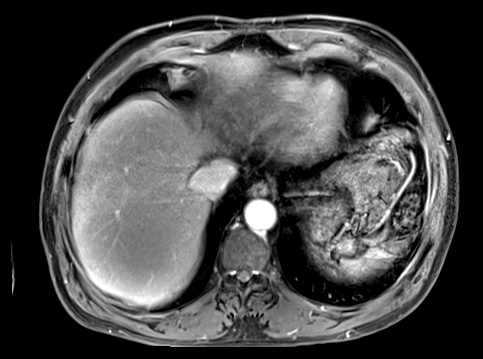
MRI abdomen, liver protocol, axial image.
Fat-suppressed T1, portal venous phase.
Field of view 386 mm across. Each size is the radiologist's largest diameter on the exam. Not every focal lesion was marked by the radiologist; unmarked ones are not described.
Findings: There is a 37 mm segment 8 lesion. It is about isointense to the liver in the portal venous phase. The radiologist also recorded an enhancing capsule in the portal venous phase. Washout in the portal venous phase was recorded for this lesion and is subtle at most on this image.
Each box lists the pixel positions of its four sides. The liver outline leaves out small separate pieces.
Bounding box of the lesion: left=93, top=175, right=124, bottom=211.
IMPRESSION: On the whole exam it was read as LI-RADS LR-5. Biopsy: moderately differentiated hepatocellular carcinoma.
Bounding box of the liver: left=71, top=101, right=220, bottom=305.